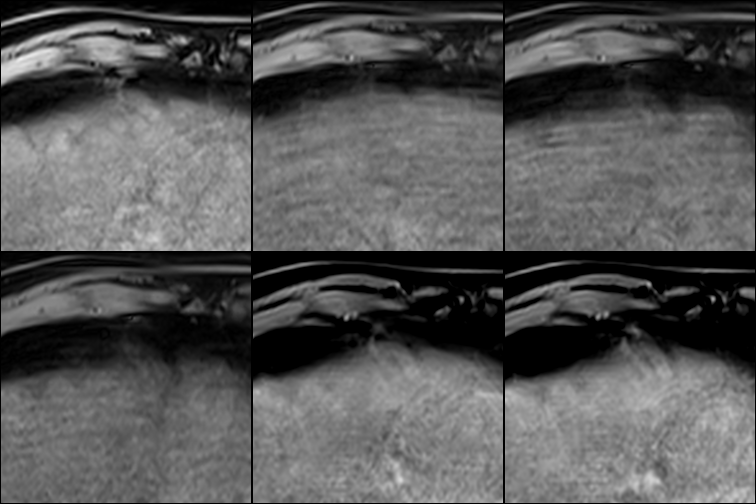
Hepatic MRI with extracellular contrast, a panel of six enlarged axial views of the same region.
Tiles from left to right. Upper row: pre-contrast T1; first of three arterial acquisitions; second of three arterial acquisitions. Lower row: arterial phase, third of three in one breath-hold; portal venous phase; delayed phase.
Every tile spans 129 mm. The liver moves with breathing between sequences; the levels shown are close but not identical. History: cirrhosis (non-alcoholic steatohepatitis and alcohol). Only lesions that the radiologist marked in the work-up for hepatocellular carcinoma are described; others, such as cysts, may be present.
Conclusion: No hepatocellular carcinoma was diagnosed in this patient.